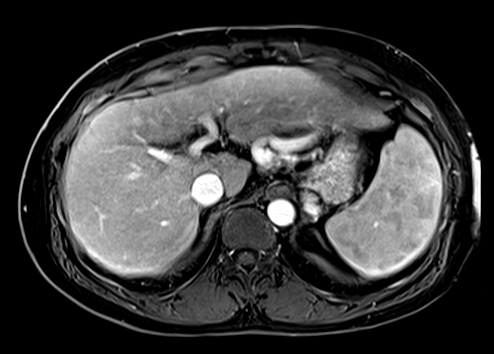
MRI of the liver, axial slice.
Portal venous phase T1 with fat suppression.
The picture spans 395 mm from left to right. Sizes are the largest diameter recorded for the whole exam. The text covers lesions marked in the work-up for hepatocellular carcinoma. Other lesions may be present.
Findings: An observation of 9 mm in segment VIII is seen. It does not wash out in the portal venous phase and shows no capsule.
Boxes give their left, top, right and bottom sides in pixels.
Bounding box of the observation: left=134, top=117, right=141, bottom=125.